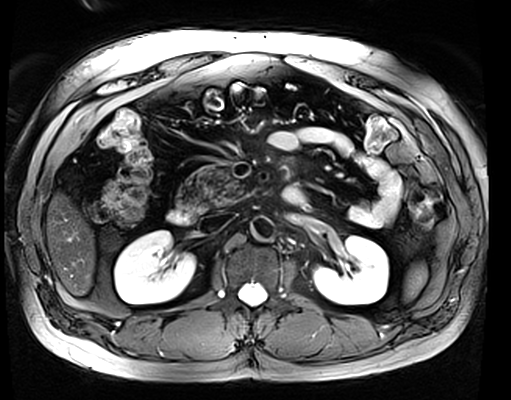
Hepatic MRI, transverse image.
T2 fat-sat.
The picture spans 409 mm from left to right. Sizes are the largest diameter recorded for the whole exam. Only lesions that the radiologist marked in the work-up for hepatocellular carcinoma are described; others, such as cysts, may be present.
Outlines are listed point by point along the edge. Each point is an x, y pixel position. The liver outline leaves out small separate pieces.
The outline of the liver runs through (56, 193) (64, 196) (69, 201) (86, 226) (91, 240) (92, 283) (91, 287) (83, 295) (75, 295) (67, 287) (59, 275) (54, 262) (50, 240) (50, 207).